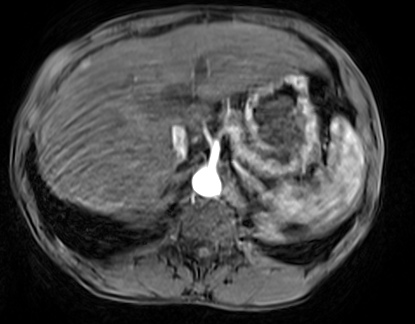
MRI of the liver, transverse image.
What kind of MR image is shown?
Arterial phase T1 with fat suppression.
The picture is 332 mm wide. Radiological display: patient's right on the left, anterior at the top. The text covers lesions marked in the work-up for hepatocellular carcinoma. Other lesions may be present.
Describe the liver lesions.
There is an 11 mm lesion in segment 5. It shows arterial phase hyperenhancement.
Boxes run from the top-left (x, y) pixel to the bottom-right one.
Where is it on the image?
Position of the lesion: (81, 60) to (90, 68).
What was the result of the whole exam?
On the whole exam it was read as LR-5 (definitely HCC). HCC by imaging criteria.